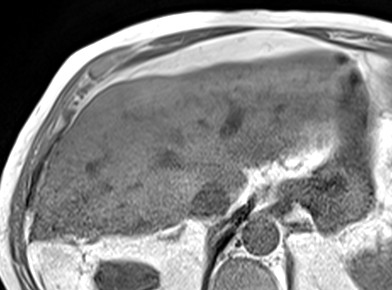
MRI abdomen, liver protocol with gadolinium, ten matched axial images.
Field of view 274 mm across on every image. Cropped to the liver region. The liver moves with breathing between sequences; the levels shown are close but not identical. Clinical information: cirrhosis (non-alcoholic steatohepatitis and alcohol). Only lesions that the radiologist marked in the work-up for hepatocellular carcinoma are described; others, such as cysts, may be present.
Image 1: In-phase T1.
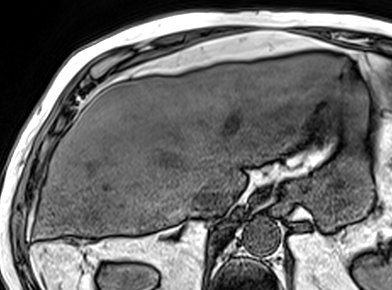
Image 2: Opposed-phase T1.
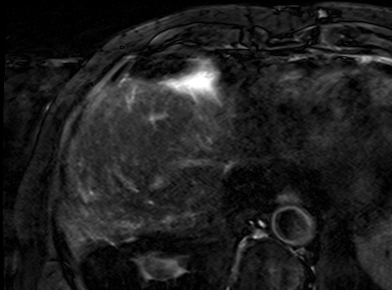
Image 3: Fat-suppressed T2.
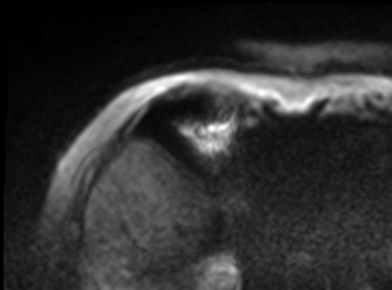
Image 4: DWI at high b-value (b = 800 s/mm²).
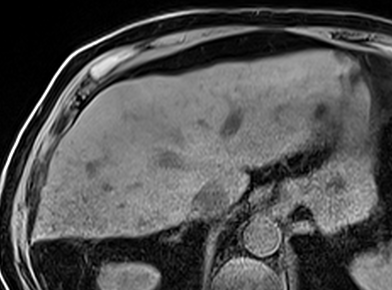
Image 5: Pre-contrast T1 with fat suppression.
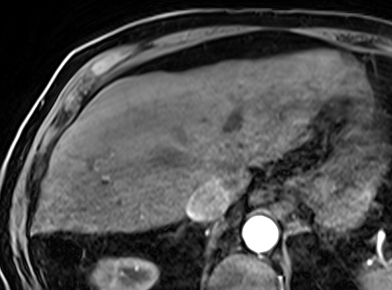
Image 6: First of three arterial acquisitions.
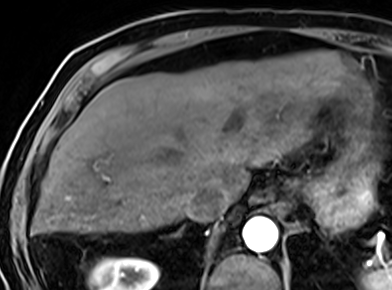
Image 7: Arterial phase, second of three in one breath-hold.
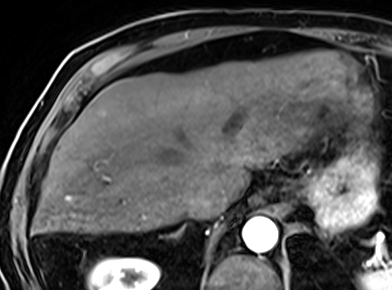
Image 8: Arterial phase, third of three in one breath-hold.
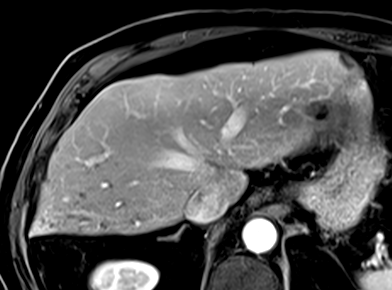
Image 9: Portal venous phase T1 with fat suppression.
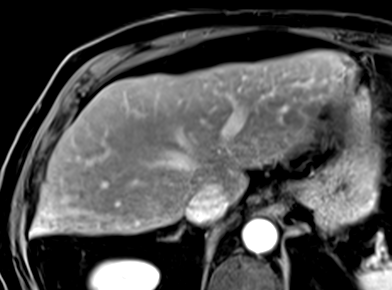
Image 10: Fat-suppressed T1, delayed phase.
Summary: This patient had no HCC.